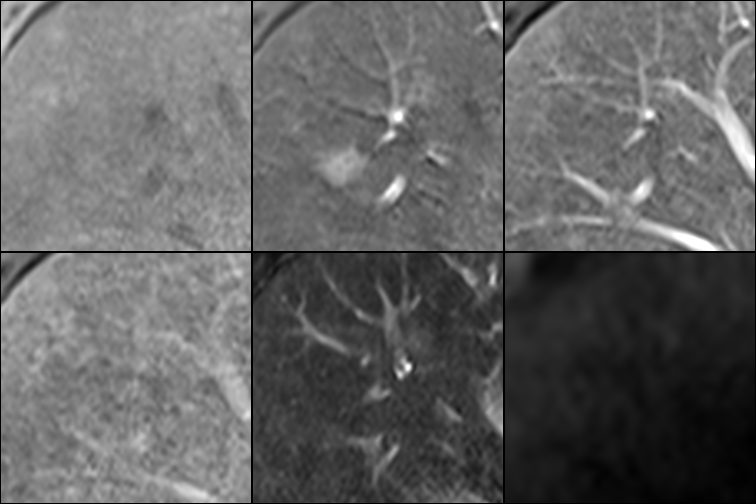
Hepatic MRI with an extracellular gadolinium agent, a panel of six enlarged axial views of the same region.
Top row, left to right: pre-contrast T1; arterial phase; portal venous phase. Bottom row: delayed phase; fat-suppressed T2; high-b DWI.
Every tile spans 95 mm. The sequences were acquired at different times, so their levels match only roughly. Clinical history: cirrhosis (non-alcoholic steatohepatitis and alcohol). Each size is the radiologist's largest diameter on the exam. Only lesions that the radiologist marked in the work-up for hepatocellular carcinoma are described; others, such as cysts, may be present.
Description: There is a 17 mm segment VIII observation. It is mildly hyperintense on pre-contrast T1. It shows arterial phase hyperenhancement. It has no correlate in the portal venous phase, in the delayed phase, on T2 or on high b-value diffusion.
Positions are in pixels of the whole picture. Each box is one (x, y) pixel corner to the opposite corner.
Position of the observation on the arterial phase tile: (326, 151) to (365, 183).
Impression: 17 mm observation in segment VIII. LR-3, intermediate probability of malignancy. Recorded as a presumed dysplastic nodule; not diagnosed as HCC.